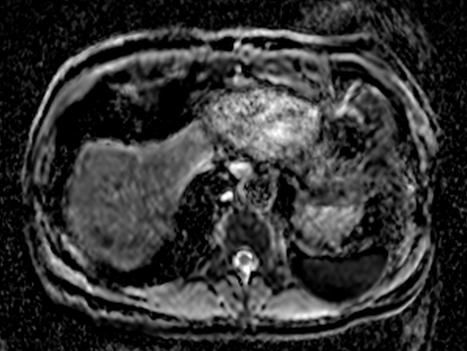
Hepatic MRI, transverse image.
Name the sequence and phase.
ADC map.
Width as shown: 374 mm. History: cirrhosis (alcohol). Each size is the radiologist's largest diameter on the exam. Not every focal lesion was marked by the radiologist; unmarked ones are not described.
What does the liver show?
No HCC was found on this exam.